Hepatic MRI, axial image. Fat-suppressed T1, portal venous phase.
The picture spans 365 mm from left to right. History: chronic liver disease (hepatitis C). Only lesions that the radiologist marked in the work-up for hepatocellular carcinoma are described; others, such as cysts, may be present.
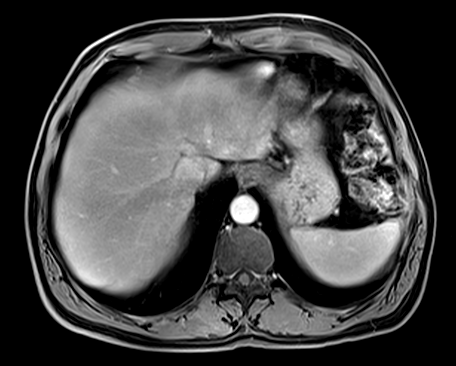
Impression: No hepatocellular carcinoma was diagnosed in this patient.
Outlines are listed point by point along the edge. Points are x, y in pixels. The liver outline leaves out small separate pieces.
Liver outline: (193, 72) (216, 72) (223, 78) (245, 86) (271, 103) (273, 122) (266, 151) (261, 156) (206, 155) (207, 160) (218, 166) (210, 180) (207, 178) (206, 166) (202, 162) (190, 155) (178, 155) (172, 162) (171, 177) (177, 187) (191, 194) (191, 210) (188, 216) (169, 242) (156, 270) (145, 281) (136, 288) (127, 291) (101, 287) (80, 275) (75, 269) (63, 251) (57, 231) (59, 191) (69, 150) (87, 111) (101, 96) (115, 86) (124, 84) (138, 89) (163, 89).